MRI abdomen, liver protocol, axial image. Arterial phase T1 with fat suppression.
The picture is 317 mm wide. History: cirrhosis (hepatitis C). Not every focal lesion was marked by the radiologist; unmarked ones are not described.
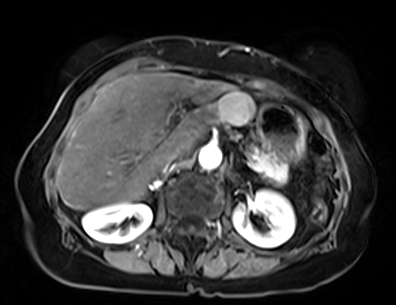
{"findings": "A 32 mm lesion in the liver is seen. It enhances more than the liver in the arterial phase.",
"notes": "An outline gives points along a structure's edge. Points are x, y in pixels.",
"position": "The outline of the lesion runs through 237,92 246,93 252,99 254,105 253,116 242,125 232,124 230,121 223,119 221,116 220,101 222,97 226,94.", "impression": "With all sequences, the radiologist's category is LI-RADS category LR-5 (definitely HCC). Biopsy: moderately differentiated hepatocellular carcinoma."}